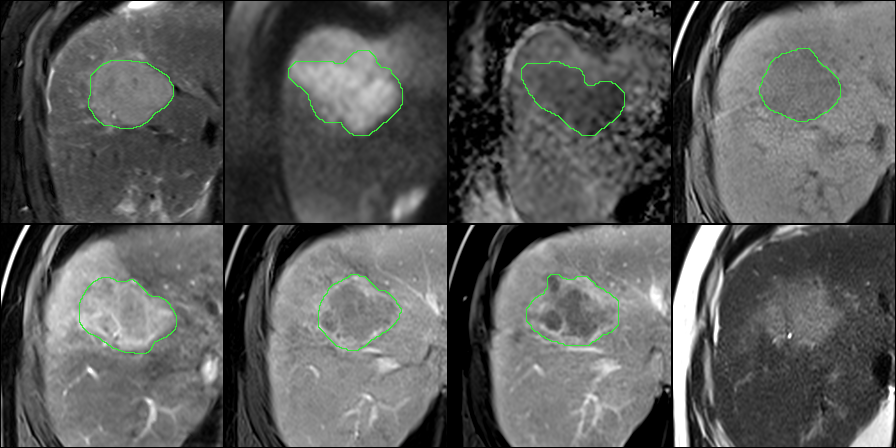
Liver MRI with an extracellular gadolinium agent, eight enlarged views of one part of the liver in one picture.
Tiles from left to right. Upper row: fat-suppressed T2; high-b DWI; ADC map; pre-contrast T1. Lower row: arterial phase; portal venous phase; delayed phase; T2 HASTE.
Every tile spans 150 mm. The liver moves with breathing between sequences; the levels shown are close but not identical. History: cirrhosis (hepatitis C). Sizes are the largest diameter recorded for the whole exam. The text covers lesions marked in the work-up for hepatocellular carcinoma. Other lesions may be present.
{"findings": "A 70 mm observation in segment 8 is seen. It is mildly hyperintense on T2. It has high signal on high b-value diffusion. It has a lower ADC than the liver. It has low signal on pre-contrast T1. It shows arterial phase hyperenhancement. It washes out in the portal venous phase and has an enhancing capsule. It is darker than the liver in the delayed phase (washout). The lesion's high signal on diffusion with a low ADC indicates restricted diffusion.",
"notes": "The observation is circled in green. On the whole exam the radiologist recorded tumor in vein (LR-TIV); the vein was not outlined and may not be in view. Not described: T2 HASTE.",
"impression": "70 mm segment 8 observation. Also recorded: mosaic architecture, blood products in the lesion and necrosis. Recorded as hepatocellular carcinoma."}